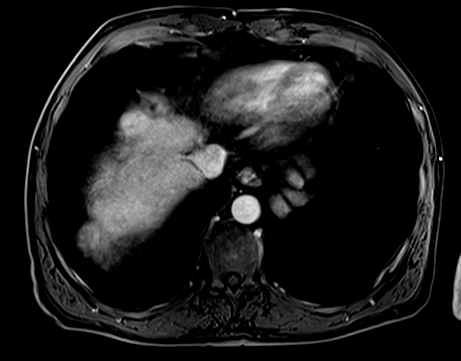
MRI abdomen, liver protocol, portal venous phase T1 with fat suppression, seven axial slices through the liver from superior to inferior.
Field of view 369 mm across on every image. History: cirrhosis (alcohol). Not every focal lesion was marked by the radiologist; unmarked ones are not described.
(1/7)
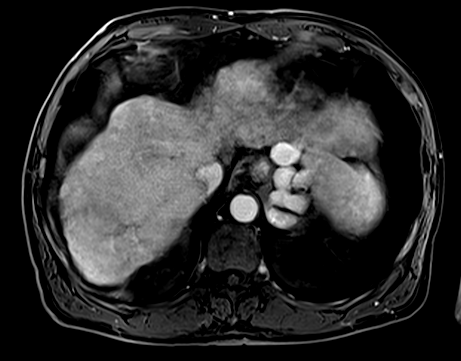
(2/7)
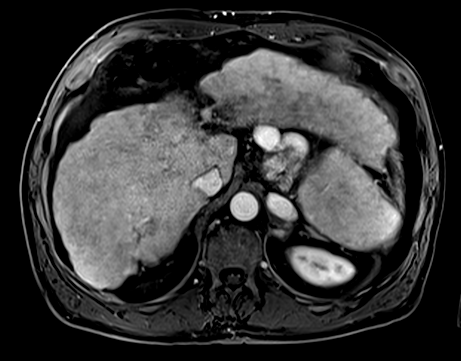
(3/7)
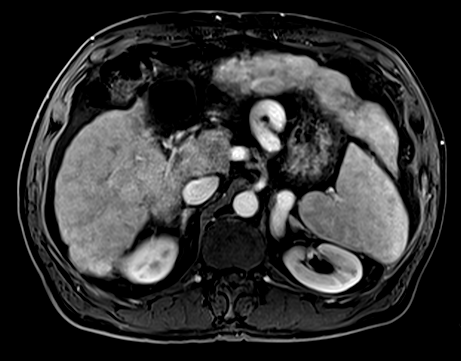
(4/7) A 1.6 cm segment VII nodule stays brighter than the liver in the portal venous phase (no washout) and has no enhancing capsule.
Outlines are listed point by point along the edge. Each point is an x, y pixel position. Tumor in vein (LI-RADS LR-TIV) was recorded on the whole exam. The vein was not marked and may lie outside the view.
The outline of the nodule in segment VII runs through 99,261 106,261 111,265 111,269 104,276 99,276 95,272 96,264.
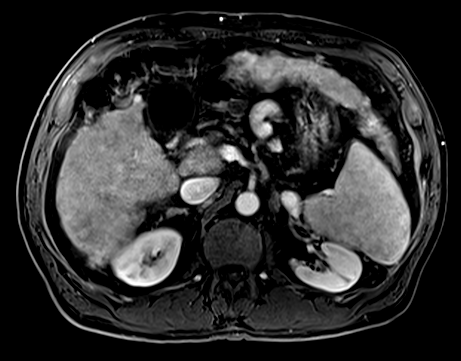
(5/7)
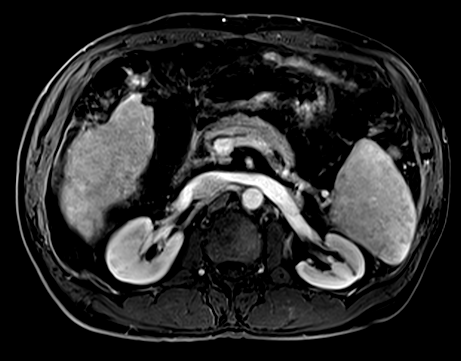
(6/7)
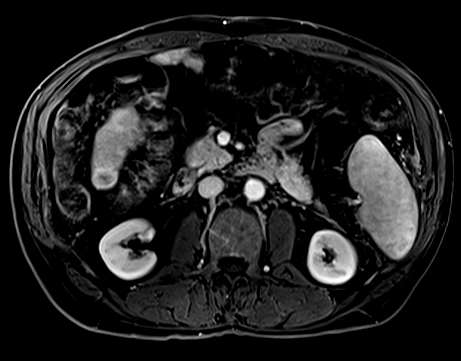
(7/7) A 2.3 cm segment VI nodule is darker than the liver in the portal venous phase (washout) and is bordered by an enhancing capsule. The outline of the nodule in segment VI runs through 99,169 109,169 117,173 116,182 111,187 98,188 92,181 95,170.
Impression: Two lesions marked on this exam: 2.3 cm nodule in segment VI, recorded as HCC; 1.6 cm nodule in segment VII, LR-3, presumed dysplastic nodule. Recorded pattern: single tumor; Barcelona criteria: early stage. The radiologist recorded extensive cirrhotic distortion and varices as a sign of portal hypertension.